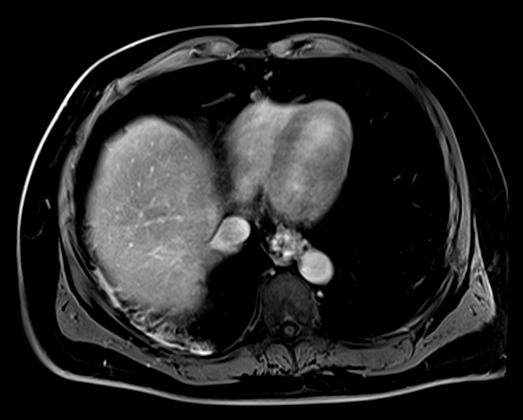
Liver MRI, axial slice.
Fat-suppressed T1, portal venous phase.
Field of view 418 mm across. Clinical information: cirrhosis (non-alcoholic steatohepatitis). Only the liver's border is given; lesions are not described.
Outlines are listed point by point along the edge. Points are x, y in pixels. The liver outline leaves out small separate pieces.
The outline of the liver runs through 148,124 160,124 165,128 169,128 196,149 203,164 206,183 212,197 212,224 206,233 206,246 212,253 212,259 203,268 203,284 201,286 198,302 193,307 180,312 161,310 148,305 122,286 101,260 90,231 93,203 97,194 106,156 114,143 125,135 129,135 135,130.